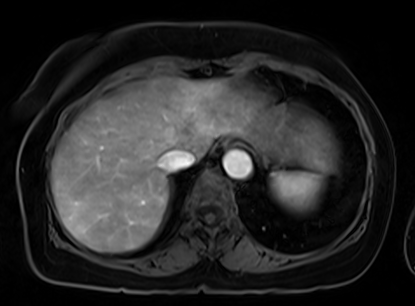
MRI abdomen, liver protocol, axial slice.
Arterial phase T1 with fat suppression.
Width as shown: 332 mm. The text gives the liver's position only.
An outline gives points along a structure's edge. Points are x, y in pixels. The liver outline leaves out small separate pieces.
The liver's border passes through 165,79 183,82 208,81 244,84 262,90 282,102 301,107 321,122 332,135 337,150 337,168 329,172 325,172 306,167 298,163 291,162 285,165 274,164 269,158 265,160 258,146 251,139 237,134 224,133 219,135 199,158 197,158 197,155 190,149 168,148 156,161 158,166 165,171 166,185 161,214 156,227 149,238 140,247 122,252 101,249 90,245 78,236 64,221 53,196 52,170 61,142 82,114 97,103 119,90 136,83.